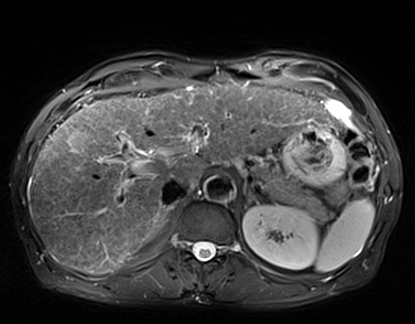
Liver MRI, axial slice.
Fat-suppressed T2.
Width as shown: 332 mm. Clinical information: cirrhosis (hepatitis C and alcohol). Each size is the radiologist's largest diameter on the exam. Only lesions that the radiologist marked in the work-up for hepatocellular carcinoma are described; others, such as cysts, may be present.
FINDINGS: 2.2 cm lesion in segment 5. It is mildly hyperintense on T2.
Summary: Reading of the full exam: LR-5 (definitely HCC). Biopsy: poorly differentiated hepatocellular carcinoma.